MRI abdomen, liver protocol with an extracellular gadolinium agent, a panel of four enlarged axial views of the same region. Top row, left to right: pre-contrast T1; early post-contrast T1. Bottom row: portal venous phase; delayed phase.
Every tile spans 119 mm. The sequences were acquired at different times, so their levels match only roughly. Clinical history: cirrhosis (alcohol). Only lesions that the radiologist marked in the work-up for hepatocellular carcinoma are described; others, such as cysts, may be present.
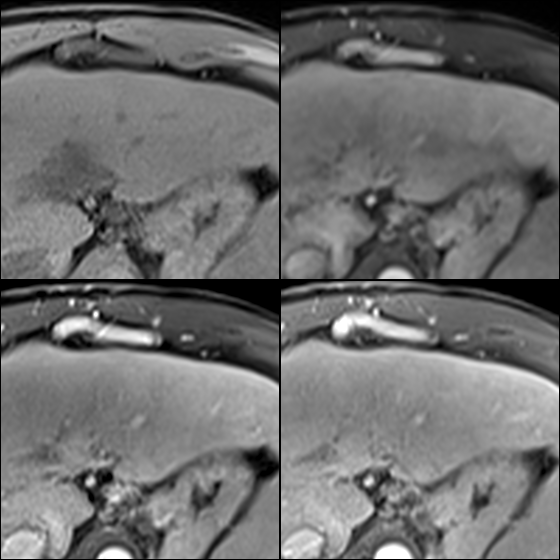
- Impression: No HCC was found on this exam.